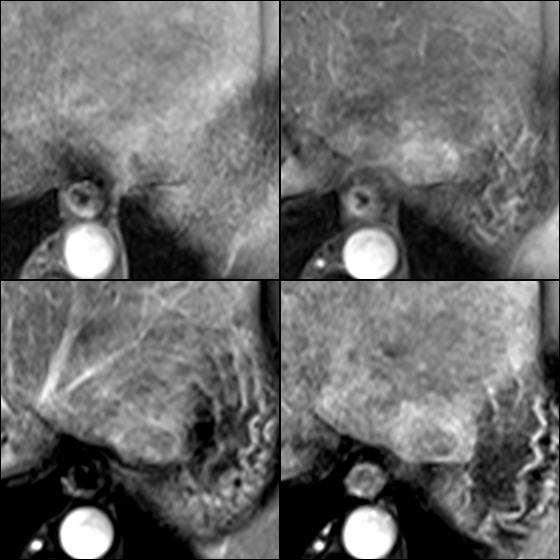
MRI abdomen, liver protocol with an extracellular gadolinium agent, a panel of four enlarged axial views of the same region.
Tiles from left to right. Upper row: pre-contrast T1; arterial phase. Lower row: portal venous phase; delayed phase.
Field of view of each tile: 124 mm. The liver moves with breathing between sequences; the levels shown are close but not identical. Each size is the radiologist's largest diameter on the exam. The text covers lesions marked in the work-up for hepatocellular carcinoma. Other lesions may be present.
FINDINGS: A 2.8 cm segment 2 nodule is seen. It is hyperenhancing in the arterial phase. It washes out in the portal venous phase. It shows washout in the delayed phase and has an enhancing capsule. It has no correlate on pre-contrast T1.
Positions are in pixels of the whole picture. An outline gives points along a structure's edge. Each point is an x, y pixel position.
On the delayed phase tile, the outline of the nodule runs through 412,422 432,422 441,425 458,442 455,452 446,458 418,458 407,455 397,445 397,437.
Conclusion: Nodule of 2.8 cm in segment 2. LR-5, definitely HCC. Diagnosed as hepatocellular carcinoma on imaging.